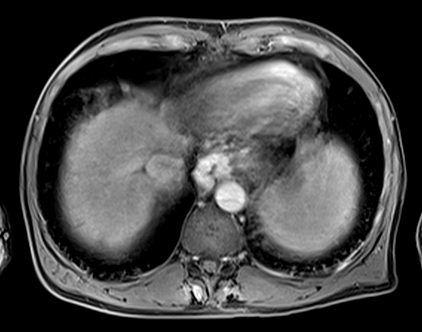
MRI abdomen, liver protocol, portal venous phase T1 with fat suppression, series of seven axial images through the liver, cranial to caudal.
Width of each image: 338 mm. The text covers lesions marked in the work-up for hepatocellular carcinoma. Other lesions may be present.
1.
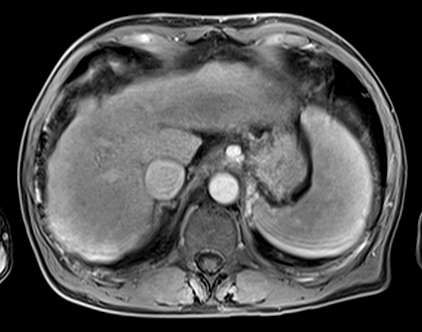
2.
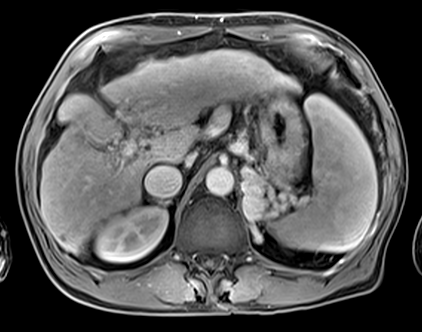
3.
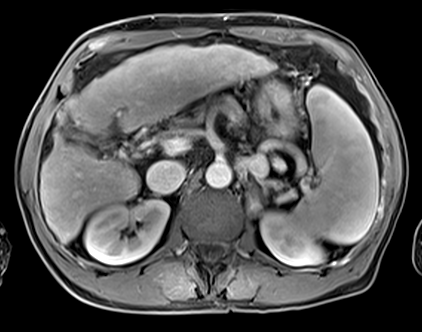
4.
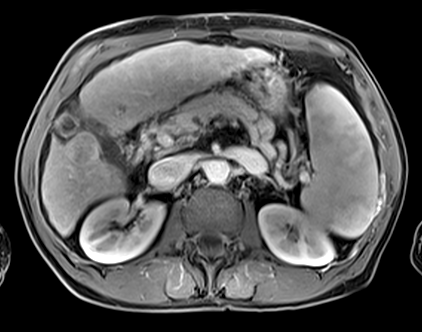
5. A 29 mm segment V nodule shows subtle washout in the portal venous phase and has an enhancing capsule.
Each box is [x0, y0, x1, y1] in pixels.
Position of the nodule: [68, 132, 98, 168].
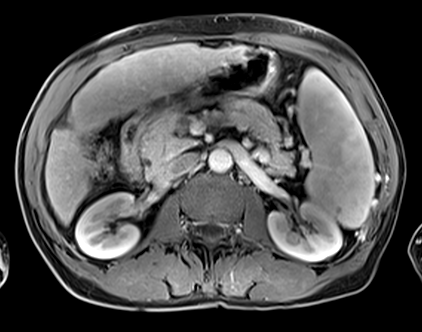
6.
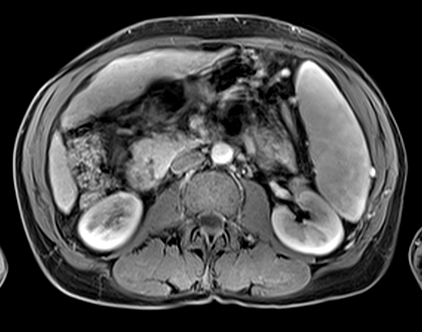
7.
Summary: One lesion marked on this exam: 29 mm nodule in segment V, LR-5, biopsy-proven HCC. Recorded pattern: single tumor; Barcelona criteria: early stage. The liver is cirrhotic. The radiologist recorded extensive cirrhotic distortion, a nodular contour and varices as a sign of portal hypertension.